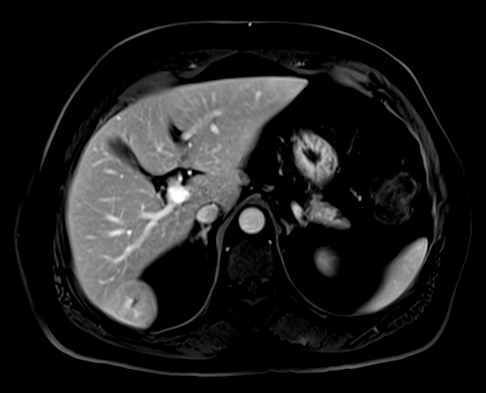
Hepatic MRI, axial slice.
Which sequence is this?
T1 fat-sat after contrast, delayed phase.
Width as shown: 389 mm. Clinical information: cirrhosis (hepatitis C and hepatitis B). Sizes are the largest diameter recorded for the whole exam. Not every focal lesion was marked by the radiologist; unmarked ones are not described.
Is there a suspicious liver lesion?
This image shows an observation of 50 mm in segments 6 and 7. It does not wash out in the delayed phase. The radiologist also recorded an enhancing capsule in the delayed phase.
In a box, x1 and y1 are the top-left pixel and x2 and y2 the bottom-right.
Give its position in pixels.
Position of the observation: x1=115 y1=283 x2=157 y2=325.
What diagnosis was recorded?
With all sequences, the radiologist's category is LR-5 (definitely HCC). Diagnosed as hepatocellular carcinoma on imaging.